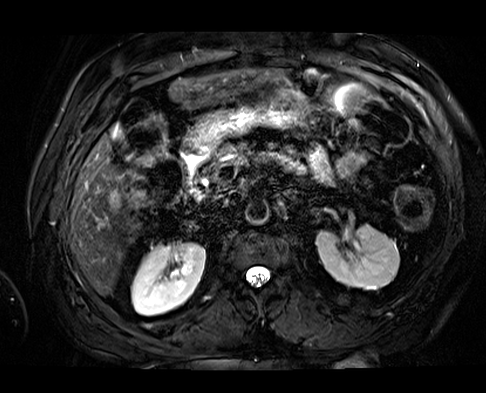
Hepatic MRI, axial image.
Fat-suppressed T2.
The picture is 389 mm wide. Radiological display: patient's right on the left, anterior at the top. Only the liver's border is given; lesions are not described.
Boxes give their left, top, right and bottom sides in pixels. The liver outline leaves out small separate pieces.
Bounding box of the liver: left=72, top=135, right=146, bottom=292. A separate part of the liver in this plane: left=171, top=69, right=290, bottom=108.